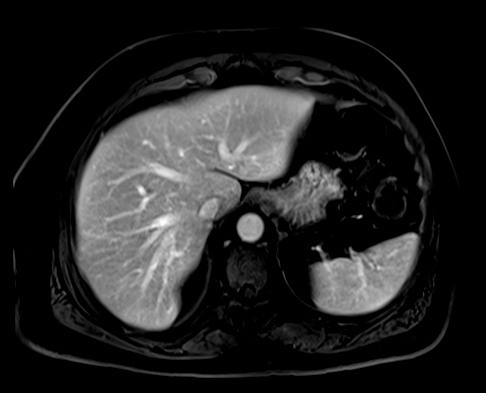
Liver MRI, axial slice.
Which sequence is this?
Fat-suppressed T1, delayed phase.
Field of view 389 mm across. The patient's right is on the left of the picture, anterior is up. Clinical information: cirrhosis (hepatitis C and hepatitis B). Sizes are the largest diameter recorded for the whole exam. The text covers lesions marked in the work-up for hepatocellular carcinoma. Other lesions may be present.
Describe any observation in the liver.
Nodule in segment 1. It has nearly the same signal as the liver in the delayed phase.
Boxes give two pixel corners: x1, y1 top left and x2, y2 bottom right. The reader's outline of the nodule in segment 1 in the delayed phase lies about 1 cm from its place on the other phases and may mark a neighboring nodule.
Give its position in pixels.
Position of the nodule: x1=225 y1=191 x2=234 y2=196.